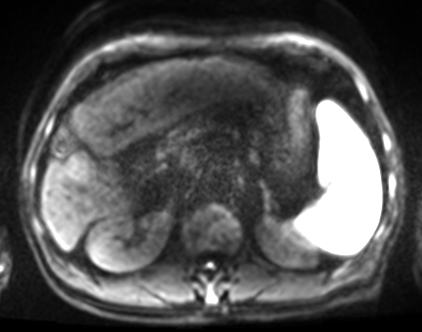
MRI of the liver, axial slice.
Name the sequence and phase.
DWI at high b-value (b = 800).
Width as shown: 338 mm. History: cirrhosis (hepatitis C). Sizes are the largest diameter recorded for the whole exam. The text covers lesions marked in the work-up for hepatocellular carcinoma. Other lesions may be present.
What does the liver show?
Lesion of 29 mm in segment V. It is brighter than the liver on high b-value diffusion.
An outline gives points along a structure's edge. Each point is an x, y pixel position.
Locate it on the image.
The outline of the lesion runs through (80, 151) (84, 151) (93, 164) (91, 169) (91, 176) (82, 182) (75, 180) (69, 174) (67, 169) (71, 155).
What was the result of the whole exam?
With all sequences, the radiologist's category is LI-RADS LR-5. Biopsy: well differentiated hepatocellular carcinoma.